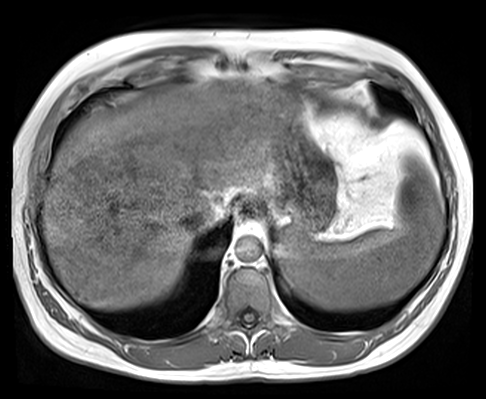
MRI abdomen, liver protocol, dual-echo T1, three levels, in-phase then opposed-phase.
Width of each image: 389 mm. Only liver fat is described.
Image 1: T1 in-phase.
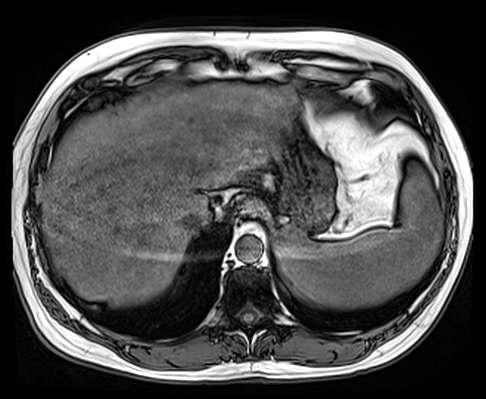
Image 2: Opposed-phase T1.
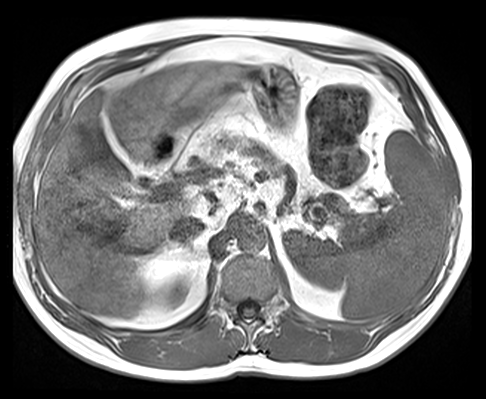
Image 3: T1 in-phase.
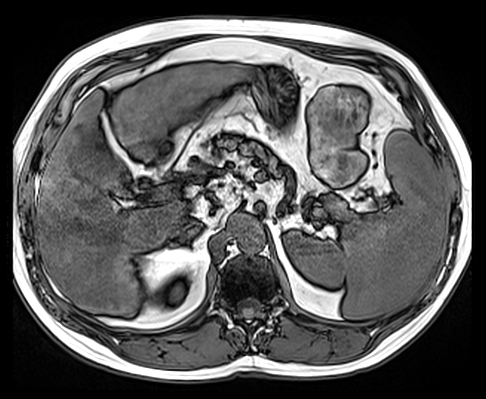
Image 4: T1 out-of-phase.
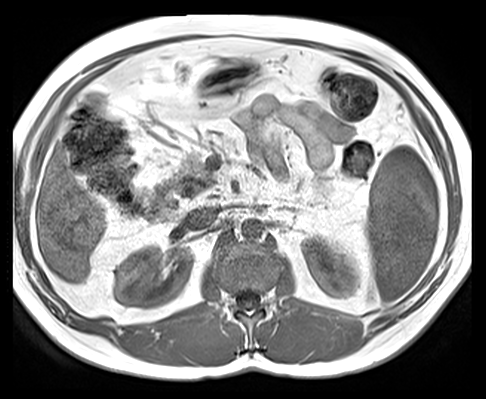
Image 5: In-phase T1.
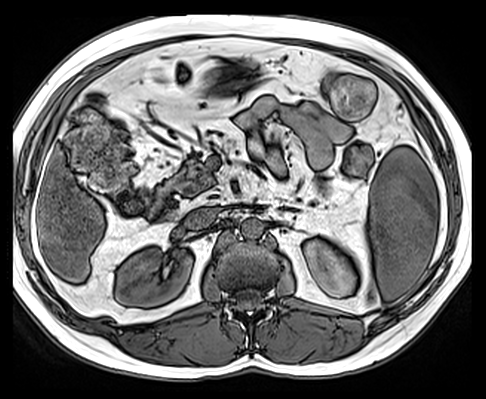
Image 6: Opposed-phase T1.
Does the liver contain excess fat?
Hepatic steatosis, recorded as grade 1 of 3. The liver loses a little signal on the opposed-phase images.